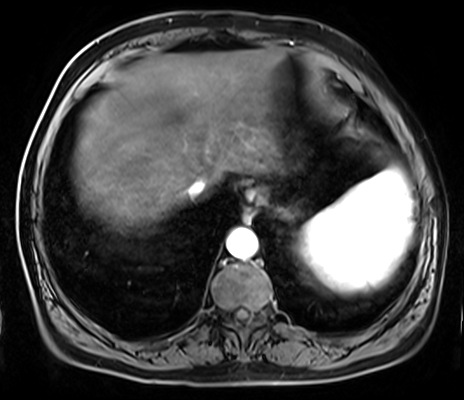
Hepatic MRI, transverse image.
Fat-suppressed T1, arterial phase.
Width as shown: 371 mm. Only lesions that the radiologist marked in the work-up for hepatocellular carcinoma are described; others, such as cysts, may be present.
No HCC was found on this exam. Background: cirrhosis.